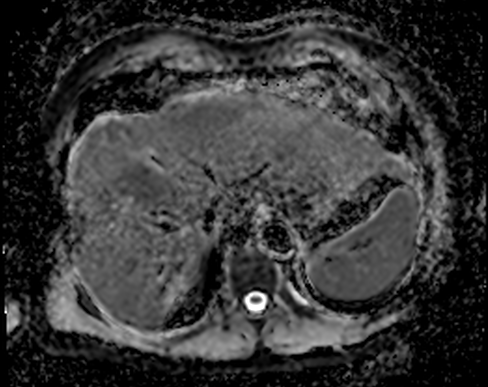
MRI abdomen, liver protocol, axial slice.
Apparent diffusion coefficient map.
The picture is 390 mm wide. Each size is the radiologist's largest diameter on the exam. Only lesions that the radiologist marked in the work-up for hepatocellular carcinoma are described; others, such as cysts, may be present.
{"findings": "7.0 cm observation in segment 8. It is dark on the ADC map. It is cut away from its widest part here.",
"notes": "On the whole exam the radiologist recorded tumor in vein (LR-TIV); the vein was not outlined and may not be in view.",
"impression": "Recorded diagnosis: HCC."}